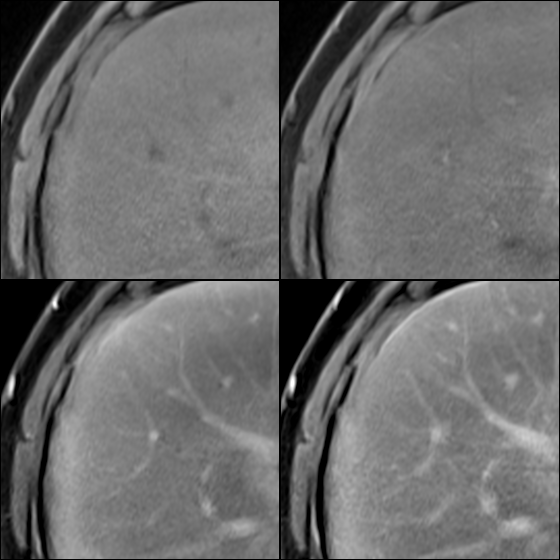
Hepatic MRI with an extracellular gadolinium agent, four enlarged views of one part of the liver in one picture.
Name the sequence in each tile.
Tiles from left to right. Upper row: pre-contrast T1; arterial phase. Lower row: portal venous phase; delayed phase.
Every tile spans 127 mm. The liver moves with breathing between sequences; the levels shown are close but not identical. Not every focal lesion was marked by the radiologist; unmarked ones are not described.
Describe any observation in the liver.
A 22 mm segment 8 lesion is seen. It has nearly the same signal as the liver on pre-contrast T1. It has no correlate in the arterial phase, in the portal venous phase or in the delayed phase. It is cut away from its widest part on these views.
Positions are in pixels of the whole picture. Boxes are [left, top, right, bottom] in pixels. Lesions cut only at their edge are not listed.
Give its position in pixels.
On the pre-contrast T1 tile, the lesion lies within [122, 132, 150, 164].
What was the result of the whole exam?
Lesion of 22 mm in segment 8. LI-RADS category LR-3 (intermediate probability of malignancy). Biopsy: dysplastic nodule.